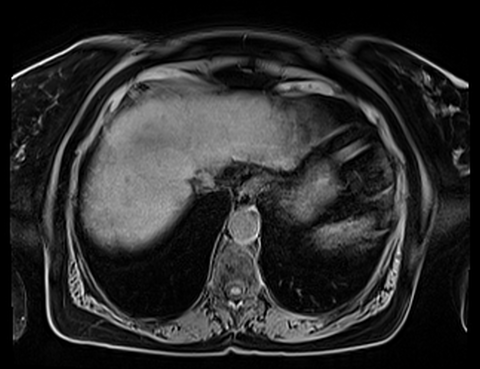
MRI abdomen, liver protocol, axial image.
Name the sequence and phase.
Pre-contrast T1 with fat suppression.
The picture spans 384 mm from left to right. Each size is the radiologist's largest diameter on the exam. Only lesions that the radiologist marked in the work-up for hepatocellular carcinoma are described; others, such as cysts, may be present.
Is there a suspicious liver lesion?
No HCC was found on this exam. Known cirrhosis.